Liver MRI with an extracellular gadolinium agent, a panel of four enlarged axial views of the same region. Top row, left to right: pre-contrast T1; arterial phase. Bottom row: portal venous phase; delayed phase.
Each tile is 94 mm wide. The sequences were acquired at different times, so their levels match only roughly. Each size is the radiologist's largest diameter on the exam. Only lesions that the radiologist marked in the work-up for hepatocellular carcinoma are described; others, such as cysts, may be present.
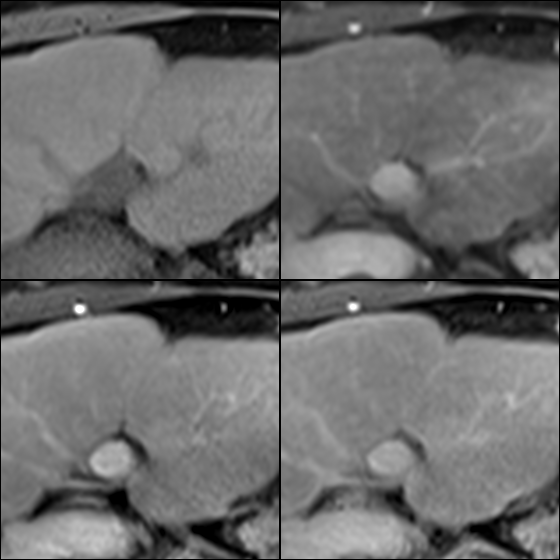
FINDINGS: This image shows a lesion of 1.6 cm in segment 3. It has nearly the same signal as the liver on pre-contrast T1. It enhances more than the liver in the arterial phase. It does not wash out in the portal venous phase and has no enhancing capsule. It does not wash out in the delayed phase.
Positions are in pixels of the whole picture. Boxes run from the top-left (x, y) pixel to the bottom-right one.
On the arterial phase tile, the lesion lies within (430, 149) to (457, 175).
Summary: 1.6 cm lesion in segment 3. Major features: arterial phase hyperenhancement. LI-RADS category LR-4 (probably HCC). The major features alone give LR-3; ancillary features allow a step up to LR-4. Tissue diagnosis: moderately differentiated HCC.